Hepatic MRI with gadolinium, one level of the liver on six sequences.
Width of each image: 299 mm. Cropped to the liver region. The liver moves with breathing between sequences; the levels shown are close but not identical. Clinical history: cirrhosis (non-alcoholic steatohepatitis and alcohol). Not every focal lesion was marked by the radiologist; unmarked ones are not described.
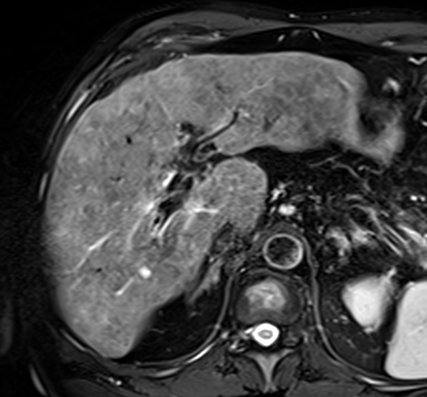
Image 1 of 6: T2 with fat suppression.
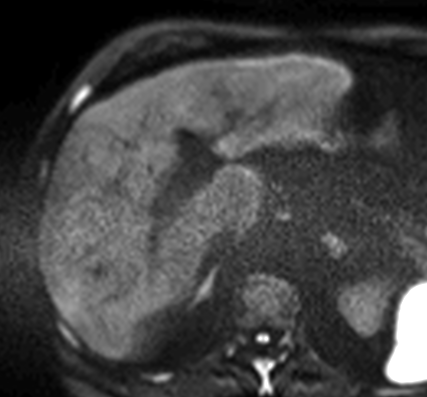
Image 2 of 6: DWI at high b-value (b = 800 s/mm²).
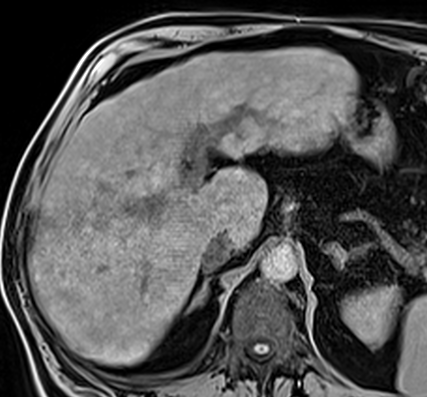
Image 3 of 6: Pre-contrast T1 with fat suppression.
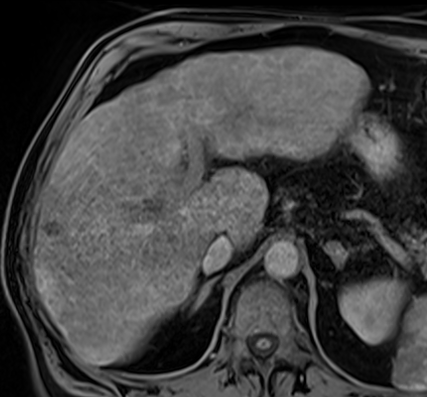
Image 4 of 6: Fat-suppressed T1, arterial phase.
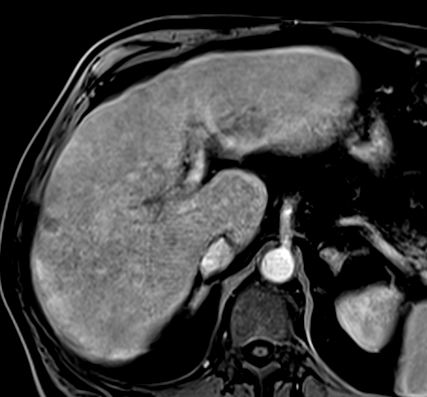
Image 5 of 6: T1 fat-sat after contrast, portal venous phase.
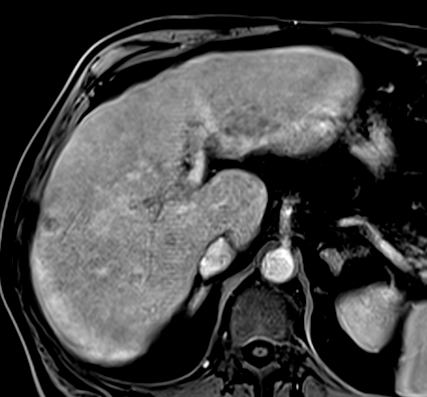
Image 6 of 6: Fat-suppressed T1, delayed phase.
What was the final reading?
This patient had no HCC.